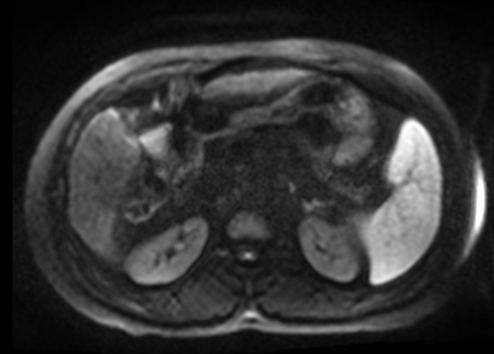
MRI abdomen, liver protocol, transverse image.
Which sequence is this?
DWI at high b-value (b = 800).
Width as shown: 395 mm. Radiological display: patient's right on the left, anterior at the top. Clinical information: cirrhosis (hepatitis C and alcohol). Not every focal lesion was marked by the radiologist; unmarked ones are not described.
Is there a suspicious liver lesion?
A 12 mm observation in segment 5 is seen. It is brighter than the liver on high b-value diffusion.
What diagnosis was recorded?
Reading of the full exam: LR-5 (definitely HCC). Diagnosed as hepatocellular carcinoma on imaging.